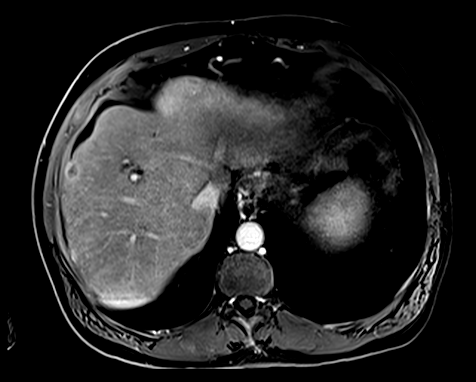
Liver MRI, axial slice.
T1 fat-sat after contrast, portal venous phase.
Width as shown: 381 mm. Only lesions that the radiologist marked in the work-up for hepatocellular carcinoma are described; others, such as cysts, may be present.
This image shows a 15 mm lesion in segment 8. It is darker than the liver in the portal venous phase (washout) and is bordered by an enhancing capsule.
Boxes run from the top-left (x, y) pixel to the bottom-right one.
The lesion lies within (65, 161) to (79, 178). Box from a second reader's outline: (65, 163) to (80, 178). On the whole exam it was read as LR-5, definitely HCC. HCC by imaging criteria.